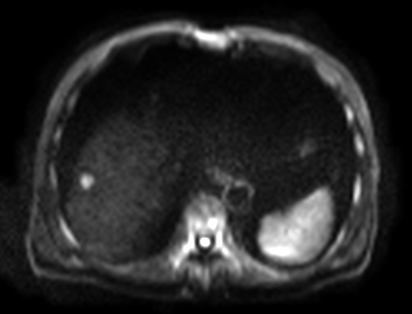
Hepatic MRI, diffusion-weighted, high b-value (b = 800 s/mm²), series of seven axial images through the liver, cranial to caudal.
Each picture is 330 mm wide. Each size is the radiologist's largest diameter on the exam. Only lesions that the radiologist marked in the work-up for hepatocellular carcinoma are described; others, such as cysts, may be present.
1. An observation of 12 mm in segment VII is brighter than the liver on high b-value diffusion.
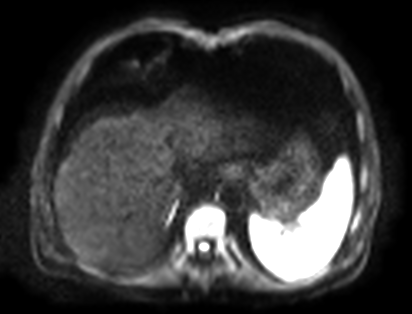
2.
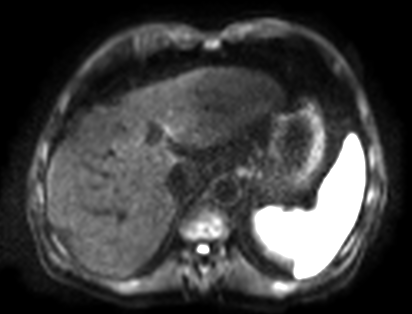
3.
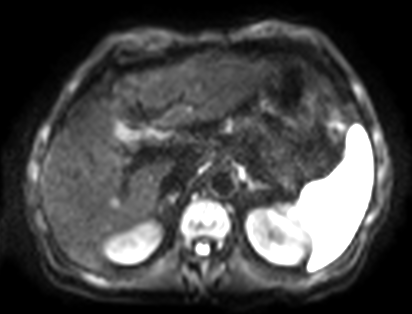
4. A 10 mm observation in segment VI is hyperintense on high b-value diffusion.
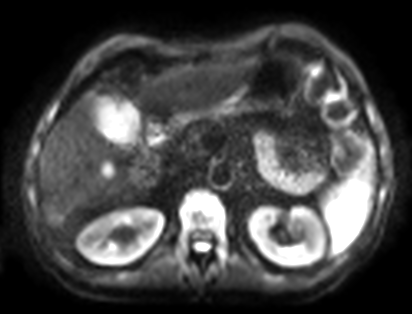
5. An observation of 15 mm in segment V is markedly hyperintense on high b-value diffusion.
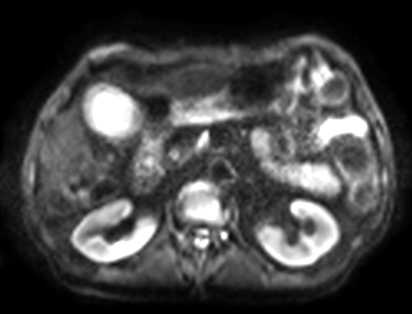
6.
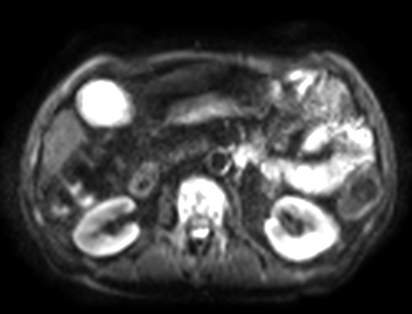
7.
{"impression": "Marked on the whole exam (three): observation of 10 mm in segment VI, LR-4, presumed dysplastic nodule; 15 mm observation in segment V, LR-4, biopsy-proven HCC; 12 mm segment VII observation, LR-4, presumed dysplastic nodule. Multiple tumors, early stage by the Barcelona criteria. Known cirrhosis. Background liver as recorded for the exam: mild cirrhotic distortion and varices as a sign of portal hypertension."}